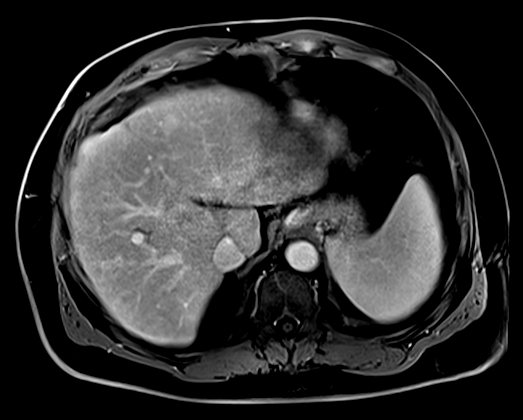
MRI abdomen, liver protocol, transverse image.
Delayed phase T1 with fat suppression.
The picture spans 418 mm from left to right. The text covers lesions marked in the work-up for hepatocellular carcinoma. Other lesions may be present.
Findings: A segment 2 lesion is seen. It remains hyperintense to the liver in the delayed phase without washout and shows no capsule.
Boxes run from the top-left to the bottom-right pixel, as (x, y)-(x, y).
The lesion lies within (162, 114)-(176, 135).
Summary: With all sequences, the radiologist's category is LR-4 (probably HCC). Recorded as a presumed dysplastic nodule; not diagnosed as HCC.